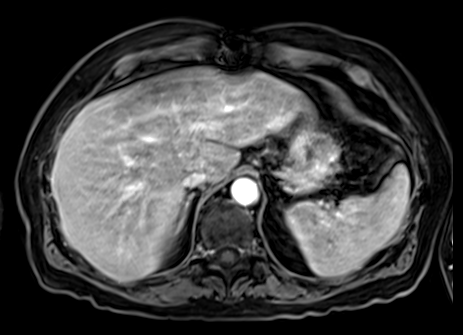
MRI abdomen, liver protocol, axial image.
Portal venous phase T1 with fat suppression.
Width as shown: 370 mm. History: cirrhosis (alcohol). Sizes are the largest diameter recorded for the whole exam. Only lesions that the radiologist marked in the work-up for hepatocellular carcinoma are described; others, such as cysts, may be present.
Findings: Lesion in segments 2 and 4. It has nearly the same signal as the liver in the portal venous phase. An enhancing capsule in the portal venous phase was recorded for this lesion. Washout in the portal venous phase was recorded for this lesion and is subtle at most on this image.
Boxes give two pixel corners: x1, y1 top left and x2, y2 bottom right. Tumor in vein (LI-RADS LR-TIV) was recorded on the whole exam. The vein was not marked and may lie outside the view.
Bounding box of the lesion: x1=180 y1=116 x2=227 y2=160.